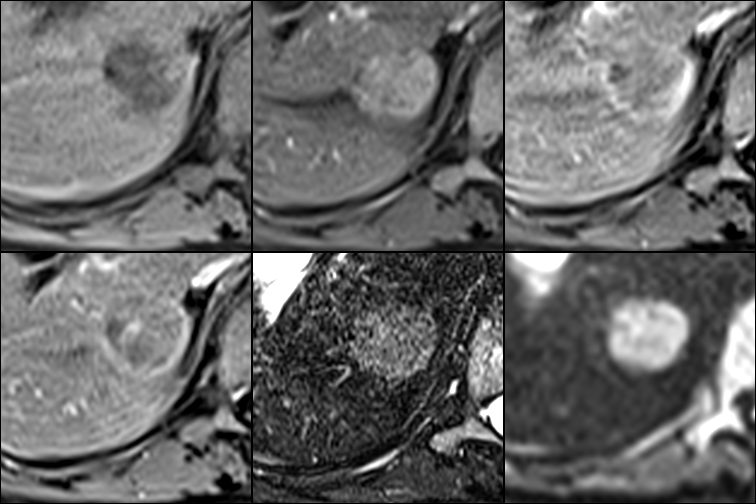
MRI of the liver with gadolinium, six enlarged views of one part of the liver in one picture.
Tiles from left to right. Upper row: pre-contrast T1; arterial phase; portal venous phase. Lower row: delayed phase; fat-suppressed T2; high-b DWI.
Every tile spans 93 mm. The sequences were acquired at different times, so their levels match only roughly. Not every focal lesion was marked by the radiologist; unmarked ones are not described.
A lesion of 3.5 cm in segment VII is seen. It is hypointense on pre-contrast T1. It enhances more than the liver in the arterial phase. It shows washout in the portal venous phase and is bordered by an enhancing capsule. It washes out in the delayed phase.
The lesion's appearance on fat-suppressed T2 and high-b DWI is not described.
Major features: arterial phase hyperenhancement, washout and an enhancing capsule. Also recorded: fat in the lesion. LI-RADS category LR-5 (definitely HCC). Tissue diagnosis: well differentiated HCC.